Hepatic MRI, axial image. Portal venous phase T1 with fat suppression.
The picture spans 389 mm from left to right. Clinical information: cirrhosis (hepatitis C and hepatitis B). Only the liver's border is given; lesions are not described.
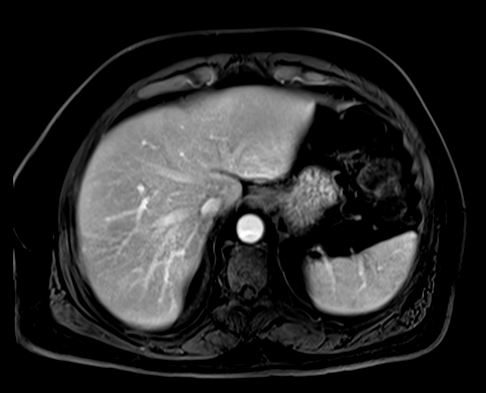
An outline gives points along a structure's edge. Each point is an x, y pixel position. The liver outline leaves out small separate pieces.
The outline of the liver runs through (227, 87) (269, 87) (272, 89) (289, 90) (291, 92) (307, 96) (310, 104) (310, 112) (306, 125) (294, 144) (286, 167) (276, 177) (268, 180) (257, 180) (227, 170) (219, 170) (217, 172) (218, 175) (224, 176) (233, 182) (238, 188) (238, 193) (236, 198) (228, 203) (218, 195) (209, 195) (199, 206) (197, 215) (202, 220) (209, 220) (208, 229) (203, 238) (196, 261) (184, 282) (175, 315) (165, 324) (136, 324) (120, 315) (102, 298) (87, 272) (86, 260) (83, 256) (80, 236) (78, 234) (78, 201) (80, 199) (81, 187) (83, 185) (84, 178) (89, 169) (90, 163) (99, 148) (105, 143) (108, 136) (124, 123) (158, 107) (163, 107) (192, 96) (225, 89).